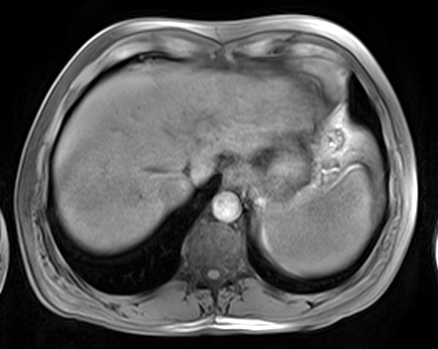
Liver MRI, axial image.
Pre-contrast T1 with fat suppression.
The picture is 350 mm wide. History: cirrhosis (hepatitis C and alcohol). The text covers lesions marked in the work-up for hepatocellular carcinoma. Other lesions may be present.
FINDINGS: There is a lesion of 3.2 cm in segment 7. It has low signal on pre-contrast T1.
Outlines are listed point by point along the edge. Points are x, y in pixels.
Outline of the lesion: 171,178 176,180 185,180 192,187 192,192 190,195 182,200 177,207 168,207 161,195 163,186.
IMPRESSION: On the whole exam it was read as LI-RADS LR-5. Biopsy showed moderately differentiated hepatocellular carcinoma.